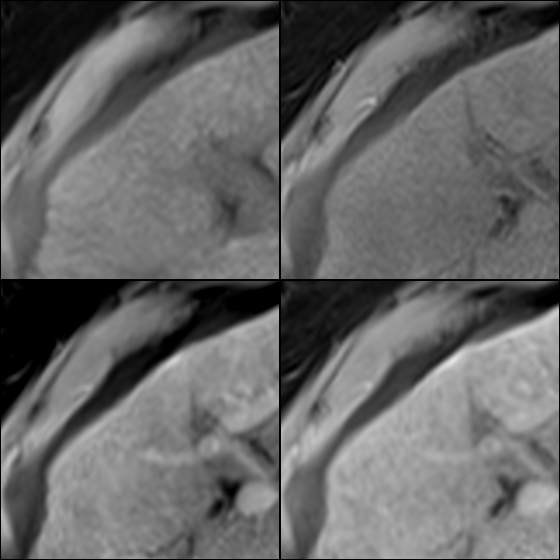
MRI abdomen, liver protocol with extracellular contrast, four enlarged views of one part of the liver in one picture.
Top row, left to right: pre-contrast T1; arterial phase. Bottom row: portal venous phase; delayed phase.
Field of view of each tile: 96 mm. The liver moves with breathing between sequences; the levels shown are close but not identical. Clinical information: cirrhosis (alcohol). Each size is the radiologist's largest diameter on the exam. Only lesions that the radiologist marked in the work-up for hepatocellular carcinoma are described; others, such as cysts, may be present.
Conclusion: No HCC was found on this exam.